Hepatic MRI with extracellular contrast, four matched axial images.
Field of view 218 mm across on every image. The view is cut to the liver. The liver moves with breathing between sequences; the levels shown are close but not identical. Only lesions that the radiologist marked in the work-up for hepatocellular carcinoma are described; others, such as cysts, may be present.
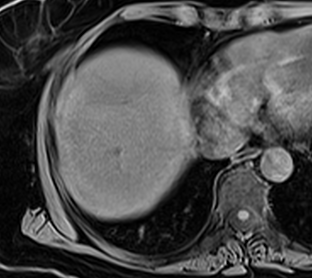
(1/4) Unenhanced T1 fat-sat.
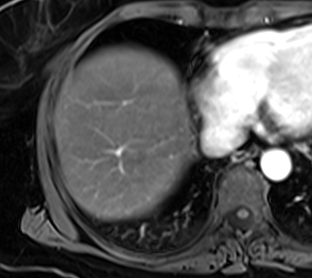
(2/4) T1 fat-sat after contrast, arterial phase.
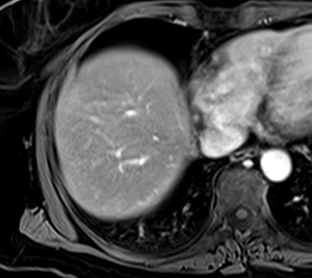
(3/4) Portal venous phase T1 with fat suppression.
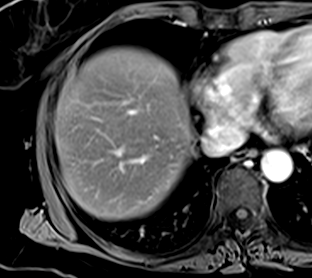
(4/4) Fat-suppressed T1, delayed phase.
Summary: No HCC was found on this exam. No cirrhosis was recorded.